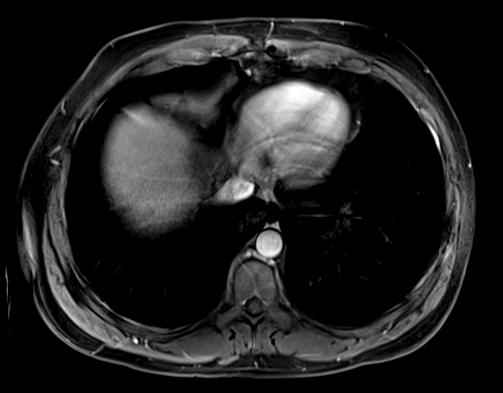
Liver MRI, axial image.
Fat-suppressed T1, portal venous phase.
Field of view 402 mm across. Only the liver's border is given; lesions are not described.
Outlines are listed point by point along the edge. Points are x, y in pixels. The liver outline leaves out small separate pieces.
The outline of the liver runs through 134,102 149,102 152,106 165,111 186,127 195,135 202,145 209,148 222,149 229,166 229,172 225,179 216,190 200,201 191,217 185,223 171,232 152,238 143,238 135,235 121,221 107,196 103,176 105,147 111,125 121,109 127,104.